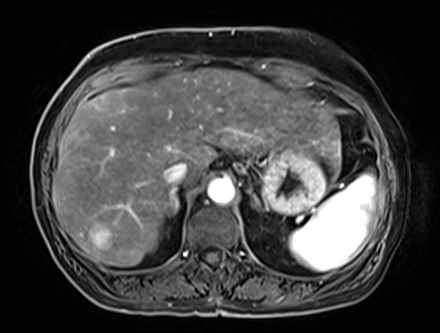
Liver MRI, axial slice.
Fat-suppressed T1, arterial phase.
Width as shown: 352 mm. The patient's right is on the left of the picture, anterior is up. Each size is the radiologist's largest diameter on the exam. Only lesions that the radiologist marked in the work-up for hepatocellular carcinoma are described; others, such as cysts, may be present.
There is a 3.0 cm observation in segment VII. It is hyperenhancing in the arterial phase.
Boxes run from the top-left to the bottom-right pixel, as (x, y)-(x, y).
The observation lies within (90, 223)-(110, 248). On the whole exam it was read as LR-5, definitely HCC. Diagnosed as hepatocellular carcinoma on imaging.